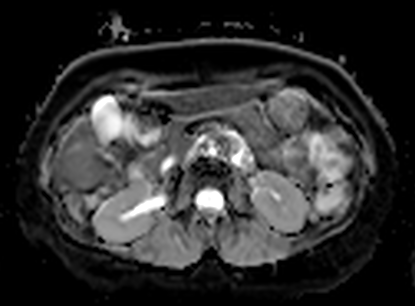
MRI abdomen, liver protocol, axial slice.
ADC map.
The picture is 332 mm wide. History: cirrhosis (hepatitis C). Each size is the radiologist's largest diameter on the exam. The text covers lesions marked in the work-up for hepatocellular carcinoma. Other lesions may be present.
This image shows an observation of 4.7 cm in segment V. It is visible on the ADC map. It is cut away from its widest part here. With all sequences, the radiologist's category is LR-5 (definitely HCC). Tissue diagnosis: well differentiated HCC.